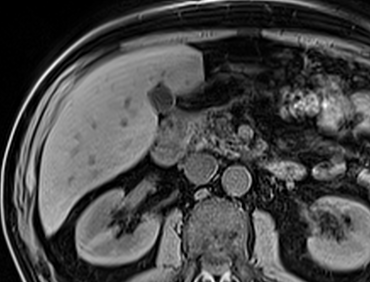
Hepatic MRI with extracellular contrast, eight matched axial images.
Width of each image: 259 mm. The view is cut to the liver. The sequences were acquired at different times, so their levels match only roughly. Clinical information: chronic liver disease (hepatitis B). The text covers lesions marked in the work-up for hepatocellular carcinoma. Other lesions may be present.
1. Pre-contrast T1 with fat suppression.
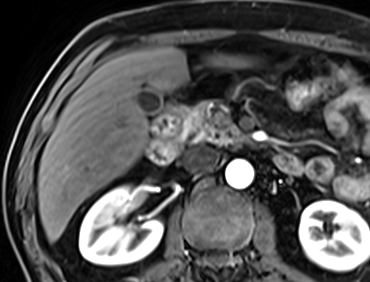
2. First of three arterial acquisitions.
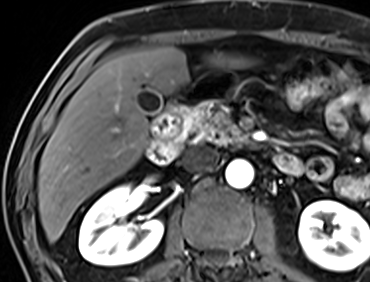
3. Arterial phase, second of three in one breath-hold.
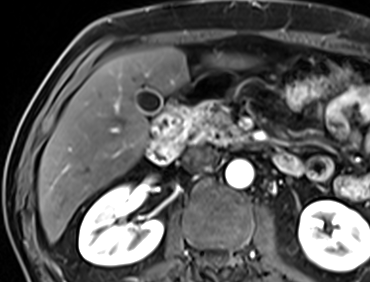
4. Arterial phase, third of three in one breath-hold.
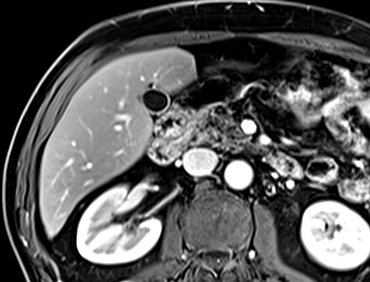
5. T1 fat-sat after contrast, portal venous phase.
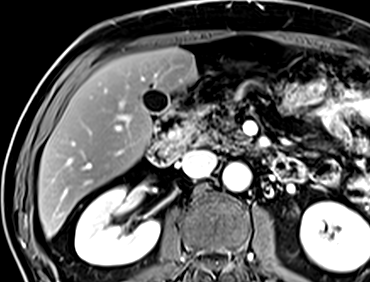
6. T1 fat-sat after contrast, delayed phase.
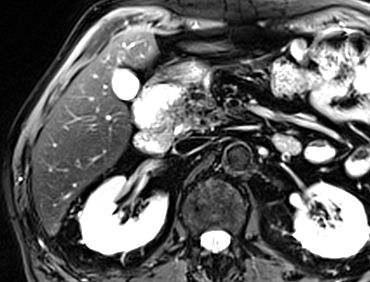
7. T2 with fat suppression.
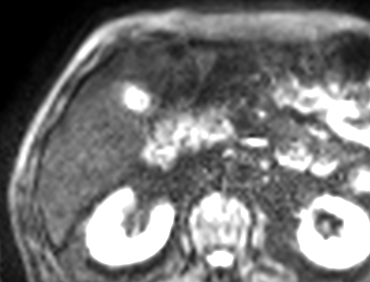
8. Diffusion-weighted, high b-value, b800.
Impression: No hepatocellular carcinoma was diagnosed in this patient.